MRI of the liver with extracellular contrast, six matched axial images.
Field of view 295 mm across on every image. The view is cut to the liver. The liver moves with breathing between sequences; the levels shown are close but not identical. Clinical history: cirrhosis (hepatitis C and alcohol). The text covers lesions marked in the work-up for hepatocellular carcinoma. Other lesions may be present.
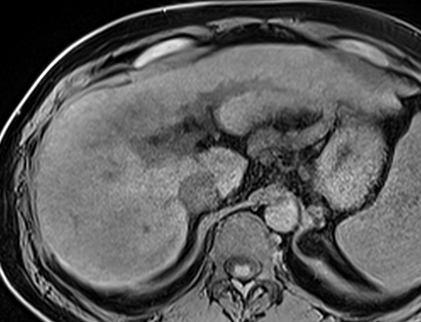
Image 1: Fat-suppressed T1 before contrast. The 9 mm segment VIII nodule has no correlate on pre-contrast T1.
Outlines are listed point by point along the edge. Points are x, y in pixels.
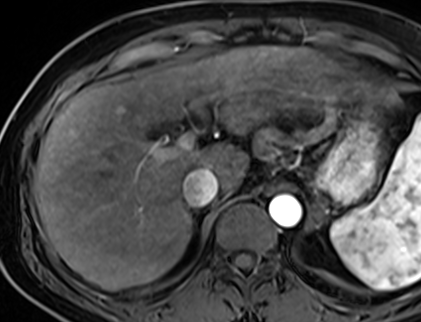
Image 2: Fat-suppressed T1, arterial phase. The nodule in segment VIII enhances more than the liver in the arterial phase. The outline of the nodule in segment VIII runs through 121,105 125,109 123,114 117,113 117,108.
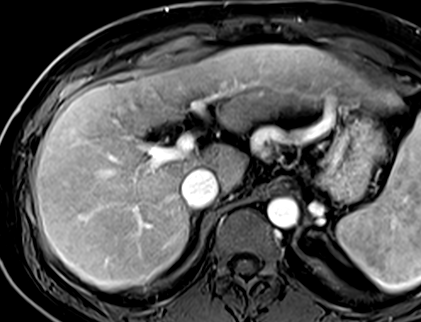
Image 3: T1 fat-sat after contrast, portal venous phase. The nodule in segment VIII does not wash out in the portal venous phase and has no enhancing capsule. The outline of the nodule in segment VIII runs through 118,107 124,108 125,114 119,114 117,112.
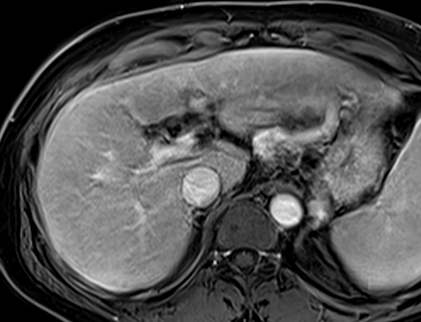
Image 4: Delayed phase T1 with fat suppression. The nodule in segment VIII has no correlate in the delayed phase.
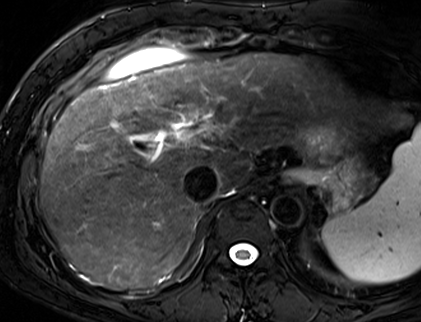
Image 5: T2 fat-sat. The nodule in segment VIII is slightly brighter than the liver on T2. Outline of the nodule in segment VIII: 115,105 118,105 121,109 120,114 117,116 112,112.
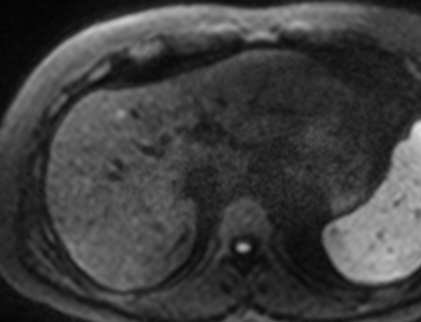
Image 6: Diffusion-weighted, high b-value (b = 800 s/mm²). The nodule in segment VIII is brighter than the liver on high b-value diffusion. The outline of the nodule in segment VIII runs through 117,109 123,109 125,111 124,118 115,115.
{"impression": "Nodule of 9 mm in segment VIII. LR-4, probably HCC. The major features alone give LR-3; ancillary features allow a step up to LR-4. Recorded as a presumed dysplastic nodule; not diagnosed as HCC. Another marked finding is a 37 mm segment II mass (LR-5, HCC by imaging)."}